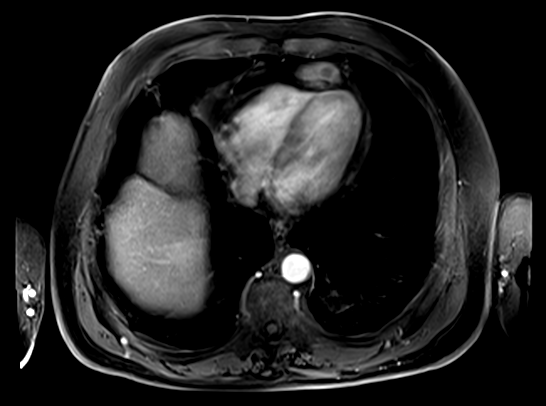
MRI abdomen, liver protocol, T1 fat-sat after contrast, delayed phase, series of seven axial images through the liver, cranial to caudal.
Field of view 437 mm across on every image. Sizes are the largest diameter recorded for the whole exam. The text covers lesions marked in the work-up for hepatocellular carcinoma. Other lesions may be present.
Image 1 of 7
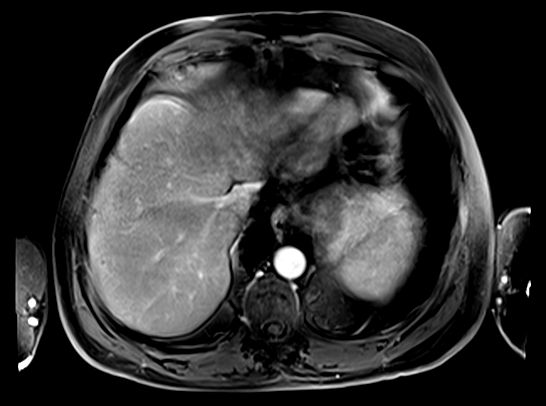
Image 2 of 7
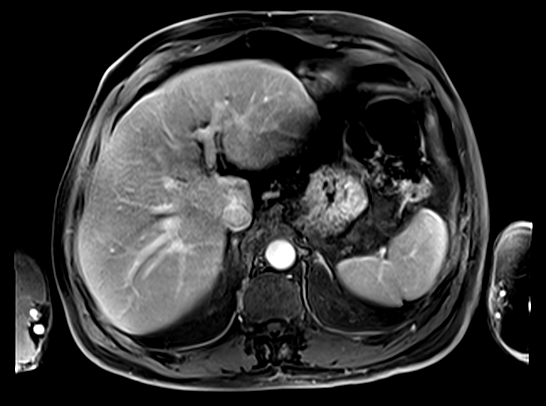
Image 3 of 7
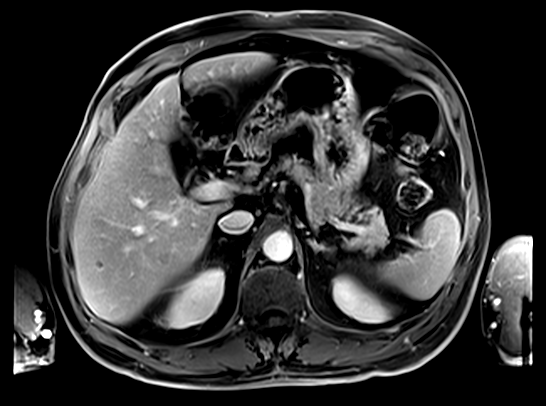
Image 4 of 7
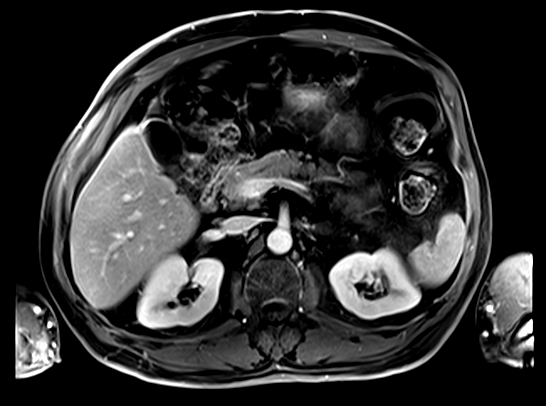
Image 5 of 7
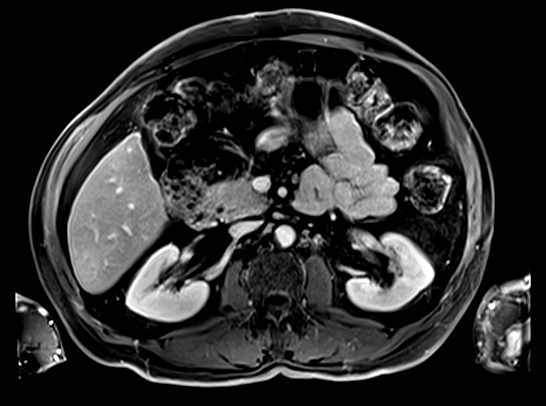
Image 6 of 7
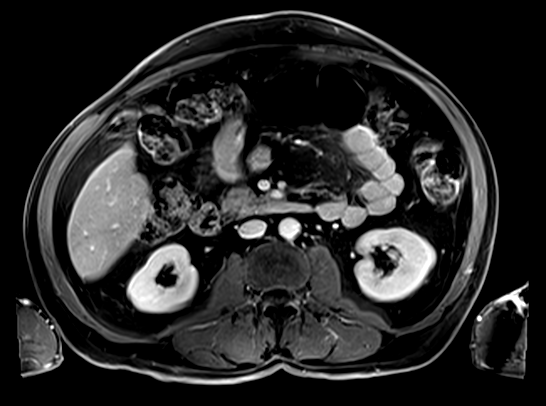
Image 7 of 7
Conclusion: No hepatocellular carcinoma was diagnosed in this patient. Known cirrhosis.